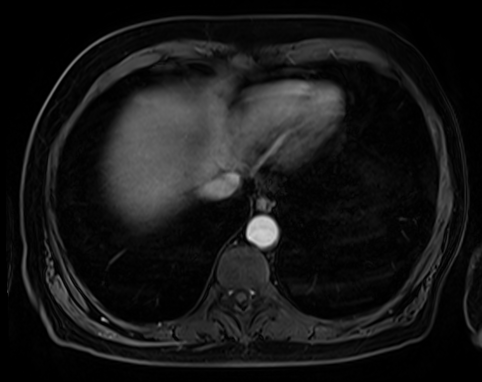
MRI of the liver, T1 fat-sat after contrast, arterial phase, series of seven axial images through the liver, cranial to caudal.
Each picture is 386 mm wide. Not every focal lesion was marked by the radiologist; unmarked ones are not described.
Image 1 of 7
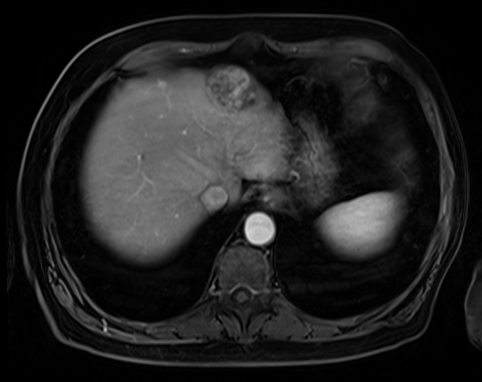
Image 2 of 7: A 6.2 cm mass in segments 2 and 3 is darker than the liver in the arterial phase.
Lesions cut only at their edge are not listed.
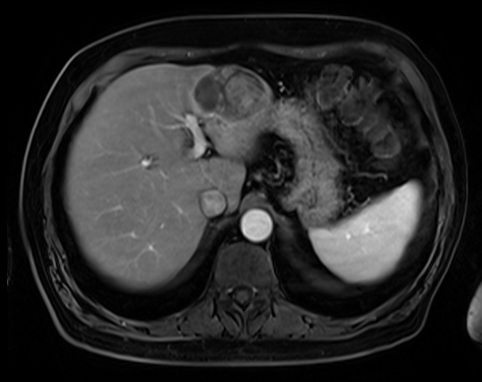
Image 3 of 7: The mass is seen again.
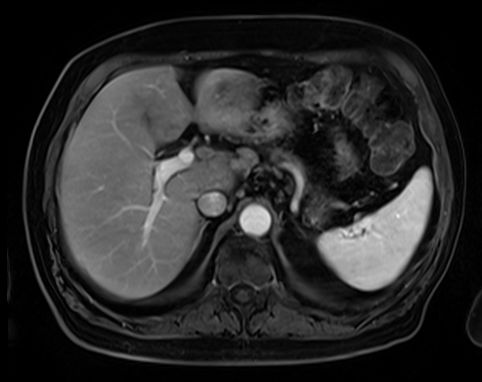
Image 4 of 7
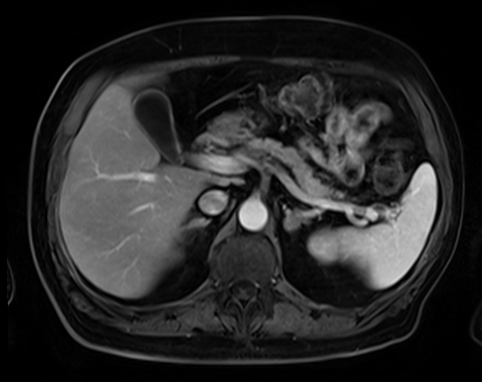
Image 5 of 7
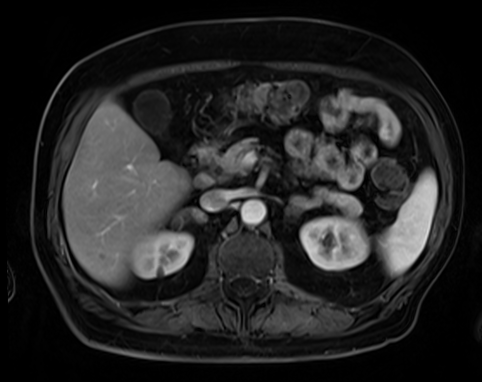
Image 6 of 7
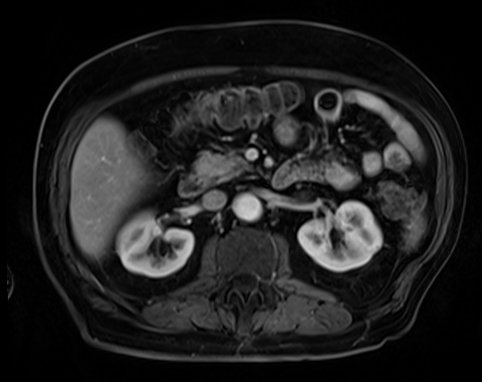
Image 7 of 7
One lesion marked on this exam: 6.2 cm mass in segments 2 and 3, LR-5, HCC by imaging. Single tumor, early stage by the Barcelona criteria. Background: cirrhosis. Background liver as recorded for the exam: mild cirrhotic distortion and varices as a sign of portal hypertension.